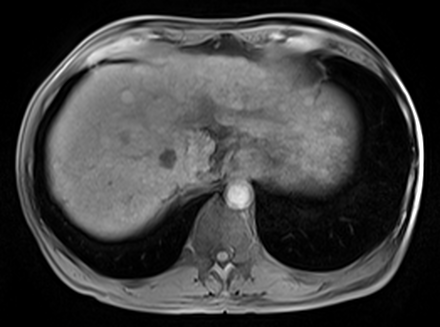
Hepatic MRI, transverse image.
Unenhanced T1 fat-sat.
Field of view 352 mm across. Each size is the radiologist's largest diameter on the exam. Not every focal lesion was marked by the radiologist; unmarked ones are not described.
Description: Lesion of 1.7 cm in segment 1. It is visible on pre-contrast T1. It is cut away from its widest part here.
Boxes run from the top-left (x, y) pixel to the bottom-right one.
The lesion lies within (196, 171) to (206, 178).
Conclusion: With all sequences, the radiologist's category is LI-RADS LR-5. Diagnosed as hepatocellular carcinoma on imaging.